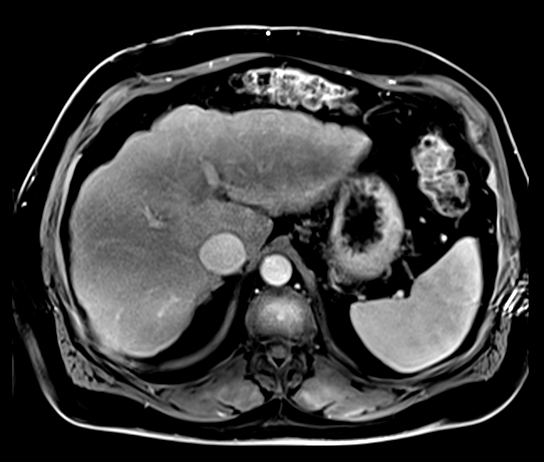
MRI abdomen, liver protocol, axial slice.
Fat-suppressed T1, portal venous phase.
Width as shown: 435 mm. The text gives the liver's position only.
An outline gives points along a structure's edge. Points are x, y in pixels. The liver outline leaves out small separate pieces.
The liver's border passes through 181,106 222,113 232,119 242,113 254,111 284,111 304,116 325,128 333,126 339,131 355,133 368,141 368,149 342,175 333,180 331,187 321,197 287,211 276,211 269,206 252,204 217,187 214,192 219,197 270,223 271,227 259,248 249,257 242,237 236,231 215,229 208,233 197,247 197,261 205,272 217,277 219,281 194,303 187,320 168,345 152,353 132,353 116,347 101,335 79,295 74,273 74,215 82,190 91,175 98,168 113,163 135,134 152,134 156,121 165,119.